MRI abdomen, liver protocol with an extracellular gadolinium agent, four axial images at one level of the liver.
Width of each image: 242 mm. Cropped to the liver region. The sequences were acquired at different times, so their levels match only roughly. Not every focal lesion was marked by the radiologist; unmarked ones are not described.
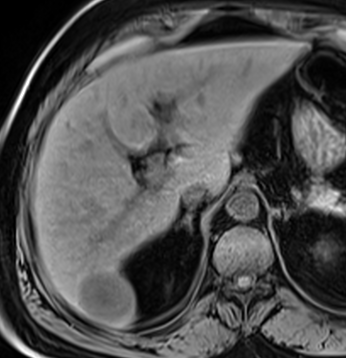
Image 1 of 4: Pre-contrast T1 with fat suppression. A lesion of 50 mm in segments VI and VII is darker than the liver on pre-contrast T1.
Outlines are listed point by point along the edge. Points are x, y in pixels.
The outline of the lesion in segments VI and VII runs through (91, 269) (115, 271) (134, 291) (136, 303) (132, 320) (121, 326) (112, 326) (108, 322) (93, 319) (84, 312) (77, 301) (77, 285) (84, 271).
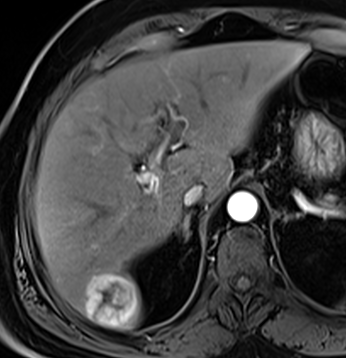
Image 2 of 4: Arterial phase T1 with fat suppression. The lesion in segments VI and VII is hyperenhancing in the arterial phase. Outline of the lesion in segments VI and VII: (105, 274) (126, 278) (134, 286) (136, 293) (134, 313) (119, 327) (105, 326) (94, 320) (86, 312) (87, 287) (93, 277).
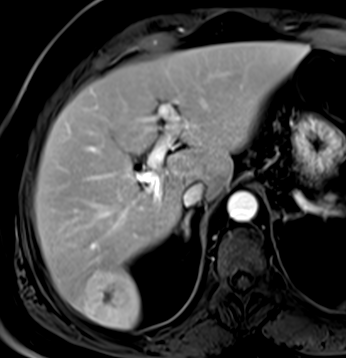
Image 3 of 4: Portal venous phase T1 with fat suppression. The lesion in segments VI and VII remains hyperintense to the liver in the portal venous phase without washout. Outline of the lesion in segments VI and VII: (97, 271) (111, 272) (117, 276) (123, 274) (135, 286) (141, 299) (141, 315) (132, 327) (111, 327) (101, 324) (86, 310) (87, 285) (91, 276).
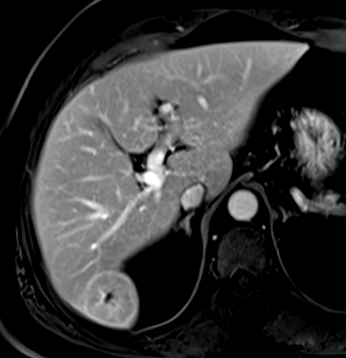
Image 4 of 4: T1 fat-sat after contrast, delayed phase. The lesion in segments VI and VII shows no washout in the delayed phase and is bordered by an enhancing capsule. The outline of the lesion in segments VI and VII runs through (101, 274) (115, 274) (125, 279) (132, 288) (137, 300) (136, 313) (132, 320) (123, 324) (109, 326) (86, 314) (87, 290) (94, 279).
Also recorded: necrosis. LR-5, definitely HCC. HCC by imaging criteria. A further 14 mm segment I lesion is also in view (LR-5, HCC by imaging).